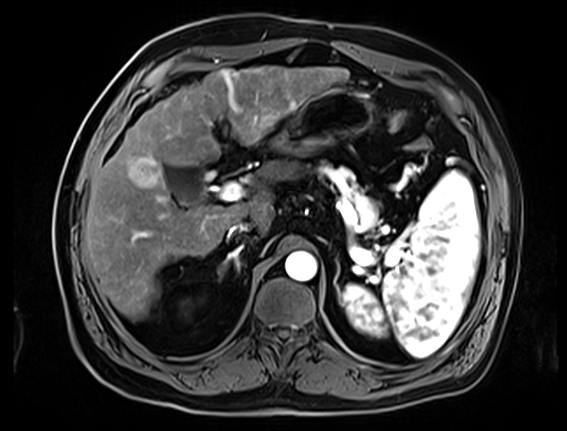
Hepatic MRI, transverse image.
Fat-suppressed T1, arterial phase.
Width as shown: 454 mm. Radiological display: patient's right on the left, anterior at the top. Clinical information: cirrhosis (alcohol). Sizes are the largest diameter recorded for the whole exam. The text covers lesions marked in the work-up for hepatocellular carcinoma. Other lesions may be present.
- Findings: Observation of 48 mm in segment V. It enhances more than the liver in the arterial phase. This slice passes off its center.
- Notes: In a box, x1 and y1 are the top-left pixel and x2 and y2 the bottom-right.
- Position: The observation lies within x1=126 y1=156 x2=160 y2=188.
- Impression: With all sequences, the radiologist's category is LI-RADS category LR-5 (definitely HCC). Tissue diagnosis: well differentiated HCC.